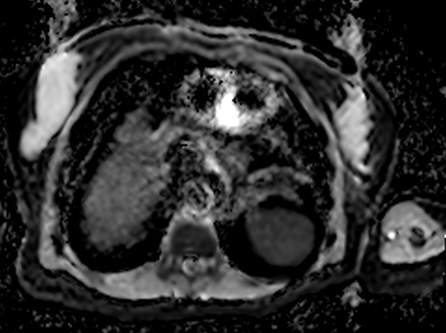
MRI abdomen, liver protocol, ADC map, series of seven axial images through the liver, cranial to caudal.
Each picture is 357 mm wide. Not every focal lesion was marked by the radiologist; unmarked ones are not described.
1.
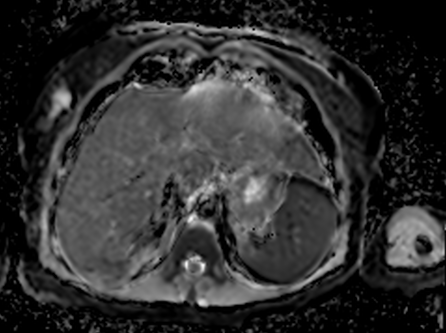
2. A nodule of 12 mm in segment 8 can be seen on the ADC map.
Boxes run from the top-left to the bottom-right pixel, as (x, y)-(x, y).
The nodule lies within (98, 155)-(112, 167).
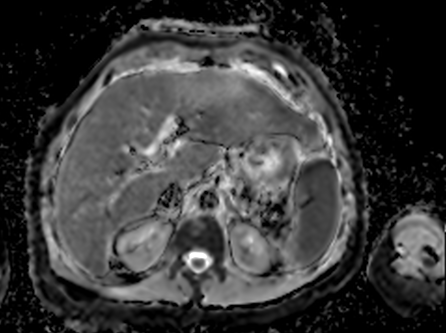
3.
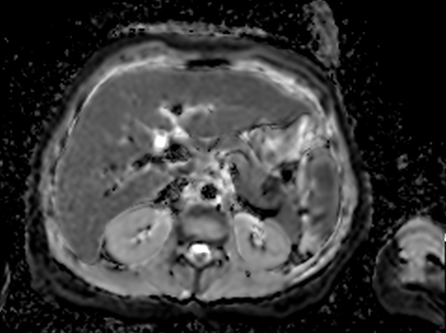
4.
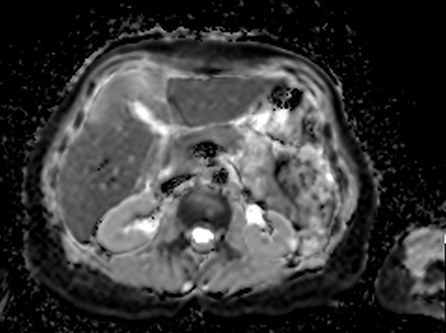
5.
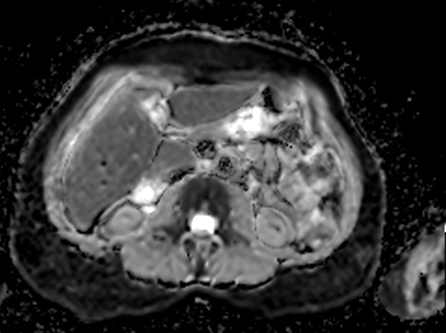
6.
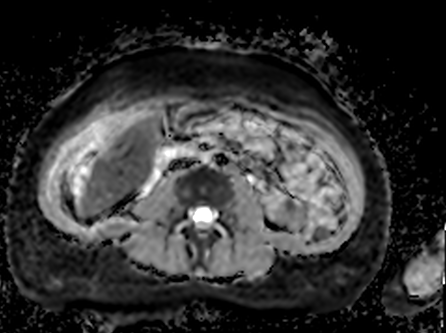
7.
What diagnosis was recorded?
Marked on the whole exam (one): 12 mm segment 8 nodule, LR-4, biopsy-proven HCC. Single tumor, very early stage by the Barcelona criteria. Known cirrhosis. The radiologist recorded mild cirrhotic distortion and varices as a sign of portal hypertension.